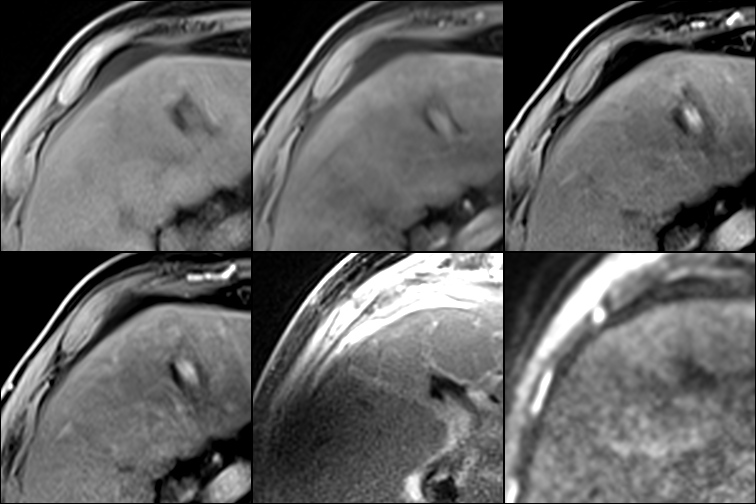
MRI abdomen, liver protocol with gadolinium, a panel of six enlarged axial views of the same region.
Tiles from left to right. Upper row: pre-contrast T1; arterial phase; portal venous phase. Lower row: delayed phase; fat-suppressed T2; high-b DWI.
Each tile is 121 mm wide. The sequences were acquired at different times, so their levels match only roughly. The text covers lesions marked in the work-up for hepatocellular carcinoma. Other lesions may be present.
This patient had no HCC. The liver is cirrhotic.